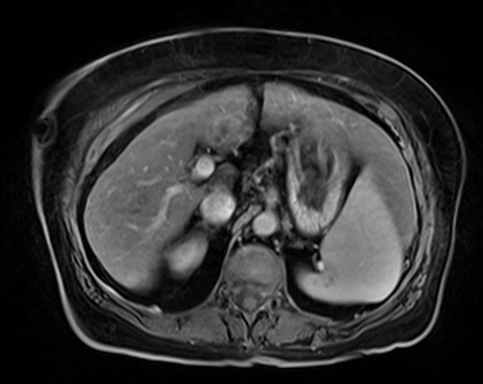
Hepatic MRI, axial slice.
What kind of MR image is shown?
T1 fat-sat after contrast, arterial phase.
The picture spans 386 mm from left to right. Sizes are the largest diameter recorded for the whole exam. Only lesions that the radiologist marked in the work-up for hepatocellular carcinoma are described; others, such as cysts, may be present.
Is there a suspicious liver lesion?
This image shows a 44 mm segment IV lesion. It is darker than the liver in the arterial phase. Arterial phase hyperenhancement was recorded for this lesion but is not obvious on this image.
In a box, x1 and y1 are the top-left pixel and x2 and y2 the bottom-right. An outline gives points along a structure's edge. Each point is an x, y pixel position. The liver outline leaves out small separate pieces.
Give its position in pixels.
Position of the lesion: x1=206 y1=112 x2=252 y2=154.
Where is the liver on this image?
Liver outline: 240,88 248,89 250,95 251,112 254,122 250,137 240,145 225,151 214,150 201,138 195,139 185,167 186,174 184,181 190,186 207,188 206,191 178,229 162,246 151,265 148,279 139,285 125,283 104,263 91,244 86,229 88,201 99,182 109,168 127,151 135,140 146,129 161,119 171,113 195,105 214,95. A separate part of the liver in this plane: 267,86 282,87 311,99 319,100 331,106 355,113 383,135 399,158 409,187 412,202 412,219 411,227 405,235 401,232 390,201 374,172 373,166 346,145 313,128 304,120 292,118 270,118 266,104 265,90.